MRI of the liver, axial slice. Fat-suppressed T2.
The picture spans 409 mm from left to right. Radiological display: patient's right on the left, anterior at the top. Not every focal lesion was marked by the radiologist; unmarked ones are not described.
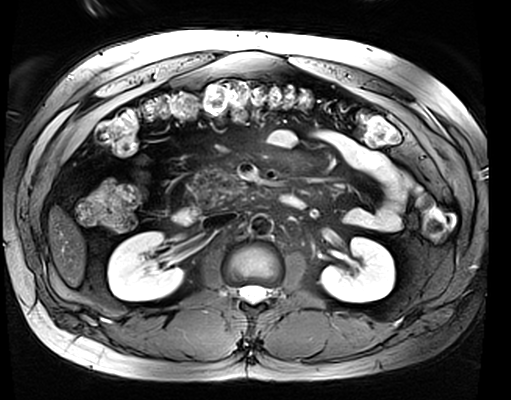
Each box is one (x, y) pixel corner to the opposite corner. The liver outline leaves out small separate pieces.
The liver lies within (50, 209) to (83, 284).